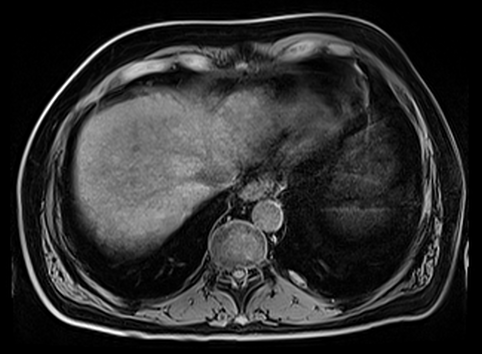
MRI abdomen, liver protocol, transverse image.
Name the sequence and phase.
Pre-contrast T1 with fat suppression.
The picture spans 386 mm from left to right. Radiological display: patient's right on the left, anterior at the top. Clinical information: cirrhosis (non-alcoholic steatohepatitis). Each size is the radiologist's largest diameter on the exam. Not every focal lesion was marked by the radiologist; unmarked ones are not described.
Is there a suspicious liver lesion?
A 9 mm observation in segment VIII is seen. It has high signal on pre-contrast T1. A 12 mm segment IV observation is seen. It is darker than the liver on pre-contrast T1.
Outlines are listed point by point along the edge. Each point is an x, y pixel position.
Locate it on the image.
The outline of the observation in segment VIII runs through (113, 157) (119, 157) (117, 163) (113, 162). The outline of the observation in segment IV runs through (171, 115) (177, 117) (180, 120) (176, 128) (171, 128) (168, 125) (168, 118).
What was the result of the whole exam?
Whole exam. The observation in segment VIII: LR-3, presumed dysplastic nodule. The observation in segment IV: LR-5, HCC by imaging.